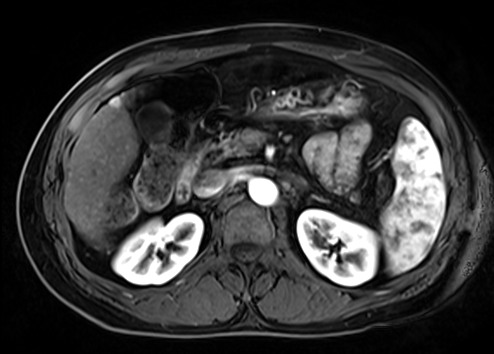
Hepatic MRI, axial image.
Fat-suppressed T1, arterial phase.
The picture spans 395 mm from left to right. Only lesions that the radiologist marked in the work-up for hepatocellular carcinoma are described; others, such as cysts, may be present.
This image shows a 12 mm segment V lesion. It enhances more than the liver in the arterial phase.
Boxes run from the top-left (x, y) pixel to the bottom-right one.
Bounding box of the lesion: (109, 97) to (121, 107). Reading of the full exam: LI-RADS category LR-5 (definitely HCC). HCC by imaging criteria.